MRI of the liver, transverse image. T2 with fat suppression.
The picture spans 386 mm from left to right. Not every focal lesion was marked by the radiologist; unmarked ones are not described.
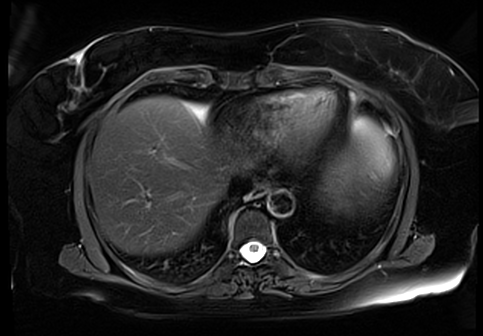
- Impression: This patient had no HCC. Chronic liver disease without cirrhosis.
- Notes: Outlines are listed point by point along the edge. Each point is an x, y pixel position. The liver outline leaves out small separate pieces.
The outline of the liver runs through (150, 98) (170, 98) (181, 104) (195, 117) (208, 134) (218, 141) (239, 161) (239, 171) (232, 173) (228, 179) (225, 188) (225, 196) (217, 201) (196, 231) (184, 243) (164, 254) (140, 254) (118, 245) (107, 228) (106, 223) (101, 218) (93, 188) (93, 152) (98, 136) (112, 121) (112, 119) (130, 107).